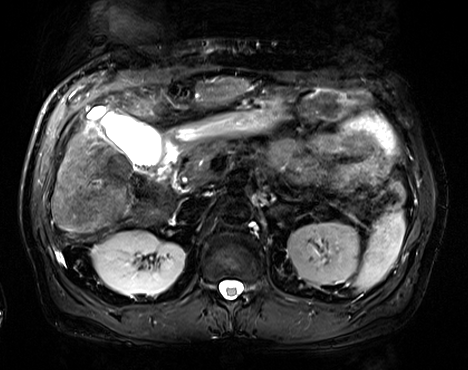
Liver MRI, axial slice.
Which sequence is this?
T2 with fat suppression.
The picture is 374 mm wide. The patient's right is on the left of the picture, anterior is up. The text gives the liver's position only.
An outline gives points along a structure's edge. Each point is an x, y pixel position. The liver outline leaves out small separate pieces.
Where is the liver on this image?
Liver outline: 89,129 91,129 98,137 110,146 116,154 121,156 131,168 154,181 163,183 173,192 174,203 163,221 153,227 146,228 134,225 125,225 109,232 69,230 61,224 56,217 56,210 54,207 59,171 72,146 83,135 85,135. A separate part of the liver in this plane: 152,89 160,89 163,91 162,96 149,106 149,109 154,116 153,119 139,116 113,100 118,96 132,93 134,91. A separate part of the liver in this plane: 230,79 245,81 247,84 238,92 230,95 205,97 198,93 198,85 222,85.